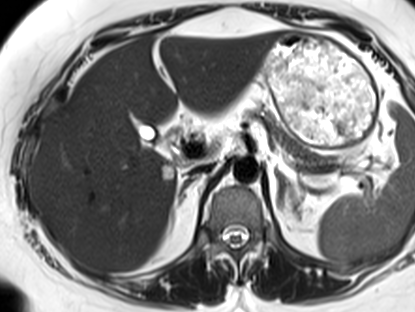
Liver MRI with an extracellular gadolinium agent, nine matched axial images.
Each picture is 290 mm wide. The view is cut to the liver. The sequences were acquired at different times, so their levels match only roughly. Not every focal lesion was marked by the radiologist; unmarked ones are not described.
Image 1 of 9: T2 HASTE.
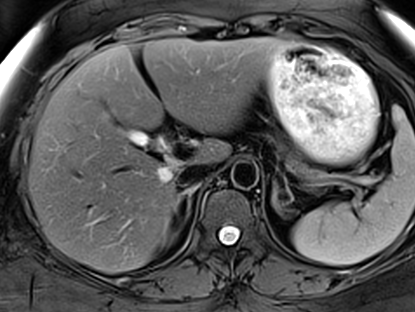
Image 2 of 9: Fat-suppressed T2. A 1.4 cm segment 5 lesion has high signal on T2.
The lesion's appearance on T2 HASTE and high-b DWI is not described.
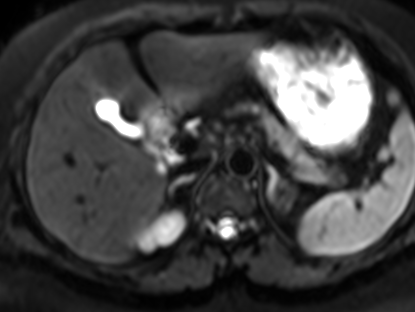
Image 3 of 9: Diffusion-weighted, low b-value (b = 50).
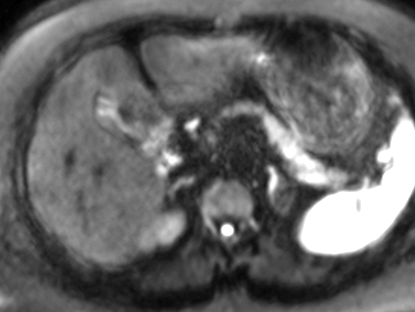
Image 4 of 9: Diffusion-weighted, high b-value (b = 800 s/mm²).
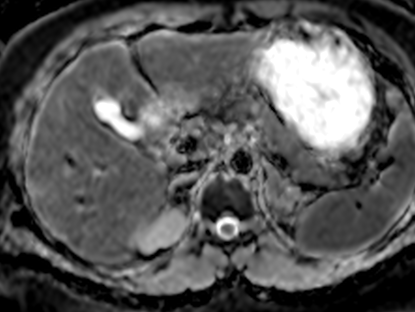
Image 5 of 9: ADC map. The lesion has no correlate on the ADC map.
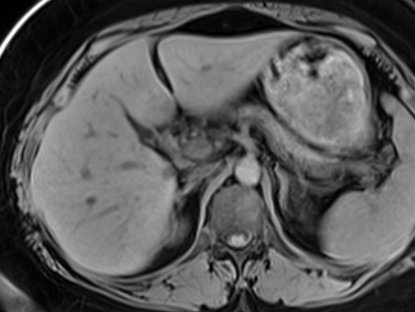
Image 6 of 9: Unenhanced T1 fat-sat. The lesion is darker than the liver on pre-contrast T1.
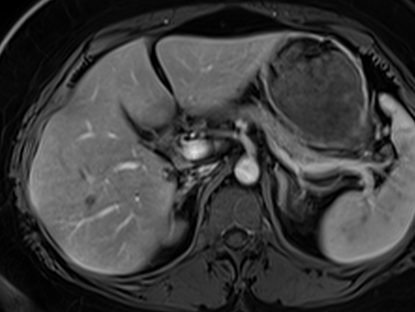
Image 7 of 9: Arterial phase T1 with fat suppression. The lesion is darker than the liver in the arterial phase.
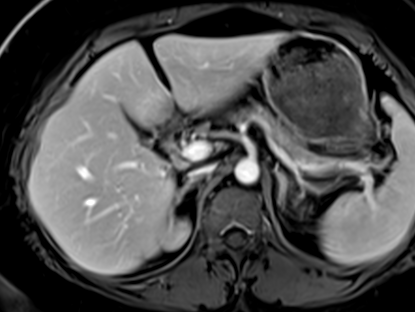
Image 8 of 9: T1 fat-sat after contrast, portal venous phase. The lesion is darker than the liver in the portal venous phase and shows no capsule.
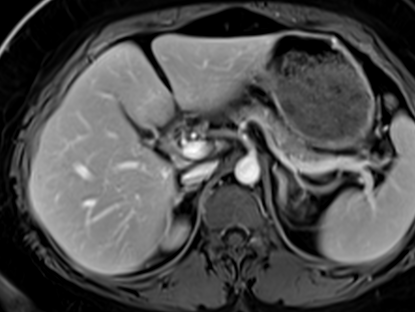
Image 9 of 9: T1 fat-sat after contrast, delayed phase. The lesion stays brighter than the liver in the delayed phase (no washout).
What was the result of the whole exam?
1.4 cm segment 5 lesion. LI-RADS category LR-2 (probably benign). Final label: hemangioma.